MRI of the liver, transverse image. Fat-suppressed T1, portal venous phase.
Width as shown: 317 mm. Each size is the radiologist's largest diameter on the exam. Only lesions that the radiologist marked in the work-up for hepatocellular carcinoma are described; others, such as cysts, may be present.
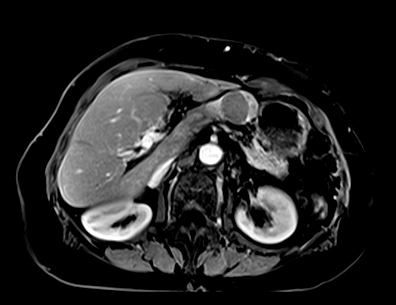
Reading: There is a 3.2 cm lesion in the liver. It is visible in the portal venous phase.